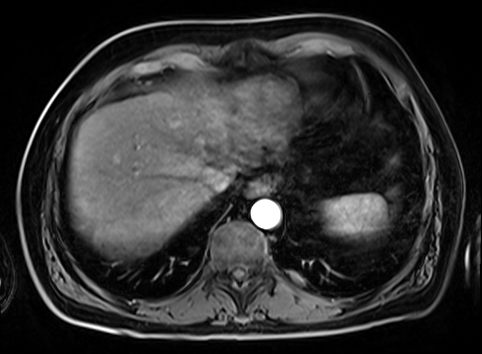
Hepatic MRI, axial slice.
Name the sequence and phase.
Arterial phase T1 with fat suppression.
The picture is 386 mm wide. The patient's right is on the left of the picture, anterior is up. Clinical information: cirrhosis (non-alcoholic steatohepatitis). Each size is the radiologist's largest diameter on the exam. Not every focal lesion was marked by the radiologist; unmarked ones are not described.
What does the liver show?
There is an observation of 9 mm in segment 8. It is hyperintense in the arterial phase. 1.2 cm segment 4 observation. It is hyperenhancing in the arterial phase.